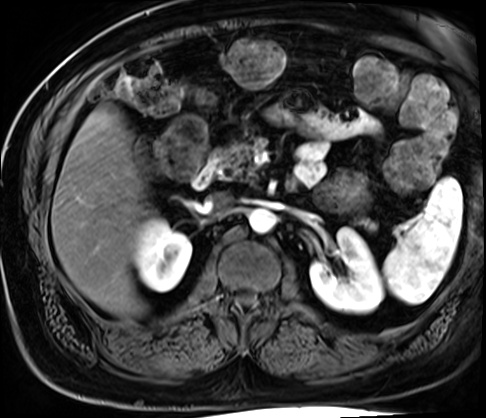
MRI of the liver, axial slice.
Fat-suppressed T1, arterial phase.
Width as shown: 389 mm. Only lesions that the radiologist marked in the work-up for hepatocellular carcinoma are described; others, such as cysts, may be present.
This patient had no HCC. Chronic liver disease without cirrhosis.
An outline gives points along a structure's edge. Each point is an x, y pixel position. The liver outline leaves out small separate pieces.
The outline of the liver runs through 113,100 118,104 126,119 132,135 136,140 146,169 144,211 132,242 128,268 130,282 145,304 144,313 119,312 101,302 96,301 86,292 68,270 62,258 53,226 54,201 57,186 67,157 91,116 99,108.